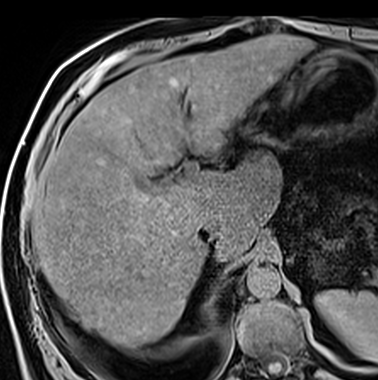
MRI of the liver with an extracellular gadolinium agent, eight axial images at one level of the liver.
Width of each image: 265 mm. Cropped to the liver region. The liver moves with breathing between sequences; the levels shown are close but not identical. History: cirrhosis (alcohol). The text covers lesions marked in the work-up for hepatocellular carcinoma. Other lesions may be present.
Image 1 of 8: Fat-suppressed T1 before contrast.
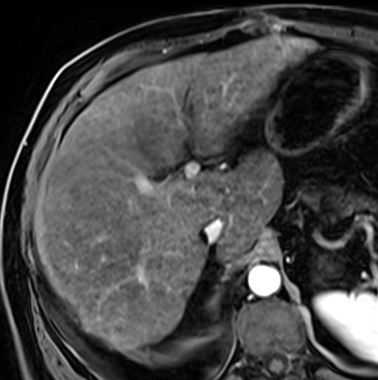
Image 2 of 8: T1 fat-sat after contrast, arterial phase.
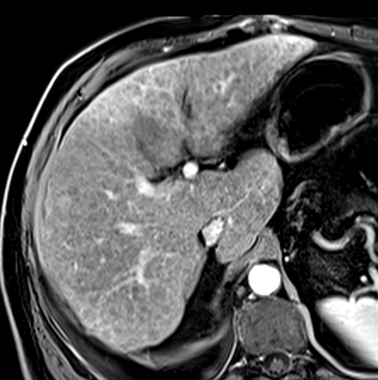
Image 3 of 8: T1 fat-sat after contrast, portal venous phase.
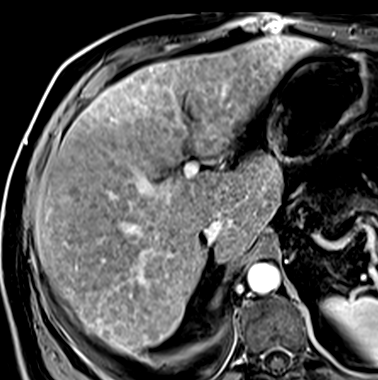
Image 4 of 8: Delayed phase T1 with fat suppression.
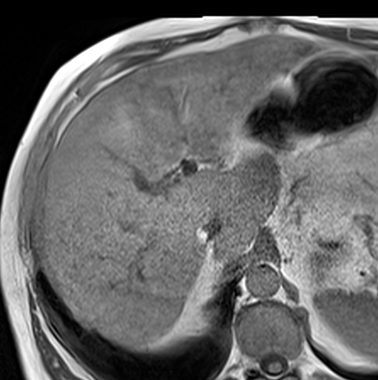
Image 5 of 8: In-phase T1.
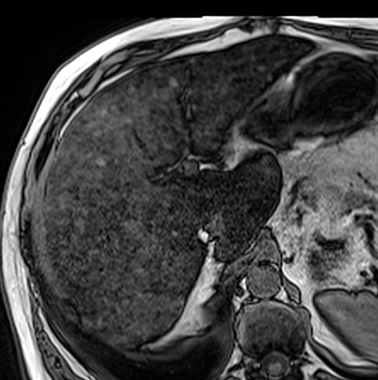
Image 6 of 8: T1 out-of-phase.
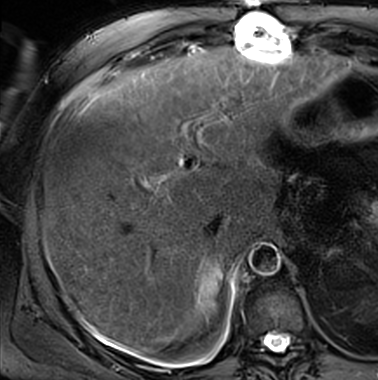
Image 7 of 8: Fat-suppressed T2.
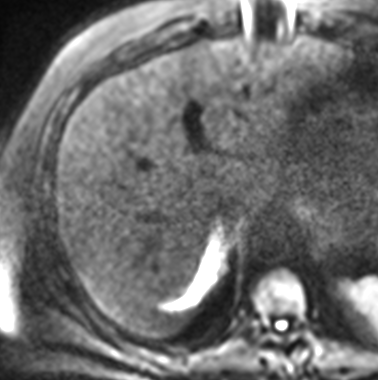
Image 8 of 8: Diffusion-weighted, high b-value (b = 800 s/mm²).
No hepatocellular carcinoma was diagnosed in this patient.